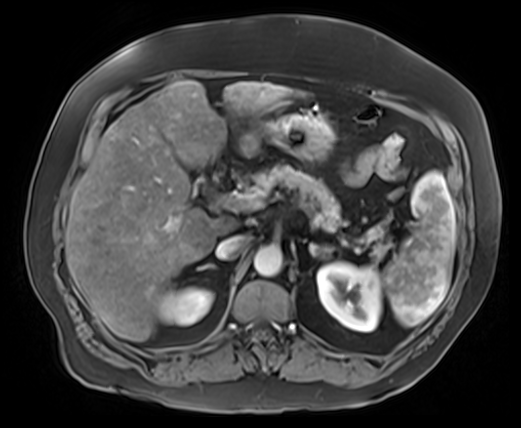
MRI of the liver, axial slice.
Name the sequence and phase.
Arterial phase T1 with fat suppression.
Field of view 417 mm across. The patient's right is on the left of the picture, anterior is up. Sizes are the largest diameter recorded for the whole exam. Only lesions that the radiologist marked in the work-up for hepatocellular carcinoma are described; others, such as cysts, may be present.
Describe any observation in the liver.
This image shows a lesion of 25 mm in segment 3. It can be seen in the arterial phase. It is cut away from its widest part here.
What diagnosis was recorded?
On the whole exam it was read as LI-RADS LR-5. HCC by imaging criteria.